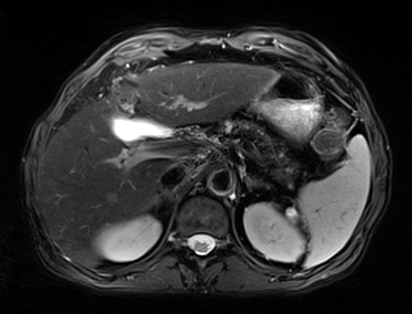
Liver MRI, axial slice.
T2 fat-sat.
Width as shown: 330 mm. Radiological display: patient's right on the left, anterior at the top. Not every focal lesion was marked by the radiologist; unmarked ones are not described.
Reading: 10 mm segment 6 lesion. It is brighter than the liver on T2.
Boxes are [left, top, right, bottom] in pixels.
Bounding box of the lesion: [107, 193, 117, 201].
Conclusion: On the whole exam it was read as LR-4, probably HCC. The radiologist's working diagnosis was a dysplastic nodule.